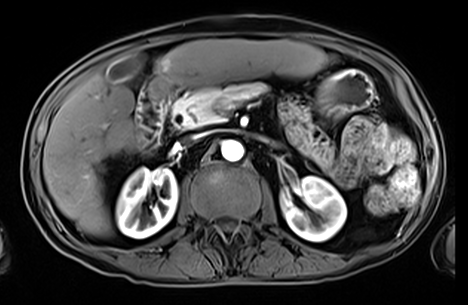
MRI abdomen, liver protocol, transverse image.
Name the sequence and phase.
Arterial phase T1 with fat suppression.
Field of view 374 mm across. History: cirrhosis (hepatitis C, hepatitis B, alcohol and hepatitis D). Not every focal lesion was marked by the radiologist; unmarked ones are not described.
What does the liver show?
This image shows a lesion of 26 mm in segment 3. It enhances slightly more than the liver in the arterial phase. This slice passes off its center. 12 mm segment 3 lesion. It is hyperenhancing in the arterial phase.
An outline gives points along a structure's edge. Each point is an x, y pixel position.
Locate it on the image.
The outline of the 26 mm lesion in segment 3 runs through 156,75 164,75 171,79 168,95 162,100 155,99 149,95 146,90 148,81. The outline of the 12 mm lesion in segment 3 runs through 165,58 169,58 169,67 166,71 163,71 161,69 161,61.
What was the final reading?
Whole exam. The 26 mm lesion in segment 3: LR-5, biopsy-proven HCC. The 12 mm lesion in segment 3: LR-4, presumed dysplastic nodule.